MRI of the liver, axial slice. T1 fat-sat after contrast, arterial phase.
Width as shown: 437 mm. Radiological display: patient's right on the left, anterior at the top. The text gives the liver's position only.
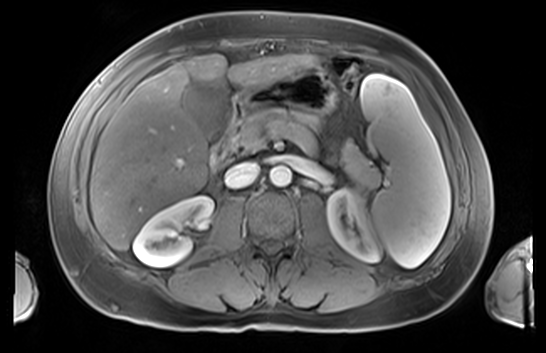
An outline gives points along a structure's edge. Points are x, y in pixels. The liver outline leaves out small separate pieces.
The outline of the liver runs through (222, 56) (311, 57) (318, 61) (318, 65) (315, 68) (299, 73) (278, 76) (276, 78) (268, 78) (264, 81) (254, 83) (237, 93) (234, 93) (222, 80) (217, 80) (215, 78) (200, 78) (198, 80) (193, 80) (187, 86) (189, 108) (196, 125) (210, 144) (206, 151) (204, 167) (199, 173) (194, 184) (189, 188) (179, 202) (173, 204) (168, 209) (146, 222) (138, 230) (137, 234) (133, 236) (132, 242) (126, 248) (118, 248) (116, 244) (109, 239) (99, 222) (87, 193) (87, 171) (91, 160) (94, 138) (99, 127) (116, 103) (144, 77) (150, 76) (158, 69) (182, 59).